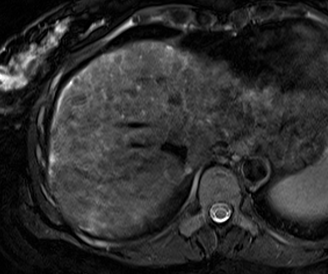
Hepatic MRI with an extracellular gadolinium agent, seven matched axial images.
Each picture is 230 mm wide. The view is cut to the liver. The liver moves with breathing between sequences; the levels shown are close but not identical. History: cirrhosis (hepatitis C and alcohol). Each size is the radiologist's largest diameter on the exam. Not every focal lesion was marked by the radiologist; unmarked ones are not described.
(1/7) T2 fat-sat. The 1.2 cm segment 4 nodule has no correlate on T2.
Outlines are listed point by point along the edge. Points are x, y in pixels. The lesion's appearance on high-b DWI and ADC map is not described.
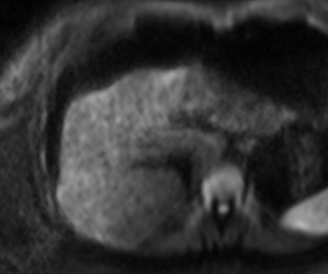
(2/7) Diffusion-weighted, high b-value (b = 600 s/mm²).
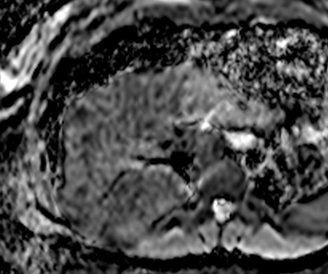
(3/7) Apparent diffusion coefficient map.
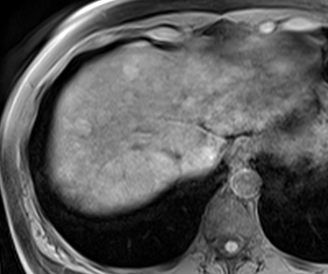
(4/7) Pre-contrast T1 with fat suppression. The nodule is hyperintense on pre-contrast T1. Outline of the nodule: 125,66 137,69 137,76 132,79 128,78 125,73.
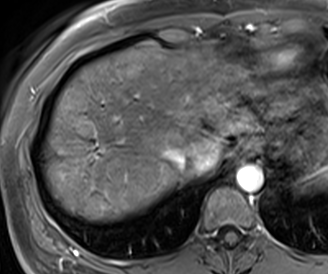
(5/7) Arterial phase T1 with fat suppression. The nodule is brighter than the liver in the arterial phase. The outline of the nodule runs through 134,65 137,67 139,75 130,77 128,75 128,69.
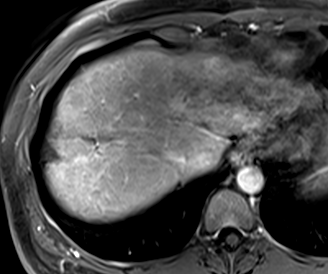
(6/7) Portal venous phase T1 with fat suppression. The nodule cannot be told from the liver in the portal venous phase.
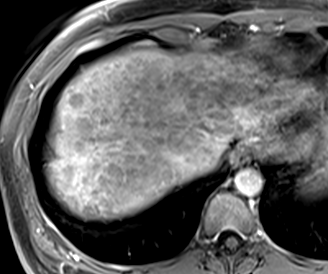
(7/7) Delayed phase T1 with fat suppression. The nodule has no correlate in the delayed phase.
Summary: 1.2 cm segment 4 nodule. LR-3, intermediate probability of malignancy. Recorded as a presumed dysplastic nodule; not diagnosed as HCC.